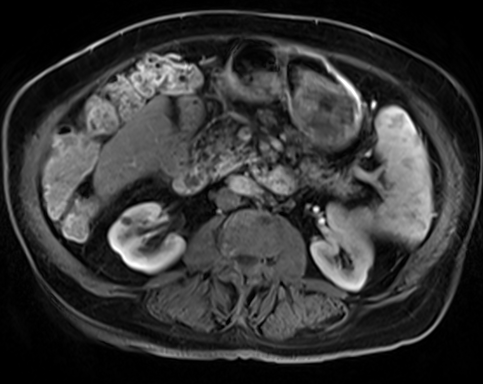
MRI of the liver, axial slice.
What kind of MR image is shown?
T1 fat-sat after contrast, arterial phase.
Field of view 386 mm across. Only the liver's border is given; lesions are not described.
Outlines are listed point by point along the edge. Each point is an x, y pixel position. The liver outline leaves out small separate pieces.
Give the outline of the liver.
The liver's border passes through 157,96 162,100 160,112 166,122 167,128 162,136 152,163 145,170 128,180 116,191 107,196 103,196 97,188 96,183 96,174 103,154 108,145 127,126 134,122 140,116 145,106.